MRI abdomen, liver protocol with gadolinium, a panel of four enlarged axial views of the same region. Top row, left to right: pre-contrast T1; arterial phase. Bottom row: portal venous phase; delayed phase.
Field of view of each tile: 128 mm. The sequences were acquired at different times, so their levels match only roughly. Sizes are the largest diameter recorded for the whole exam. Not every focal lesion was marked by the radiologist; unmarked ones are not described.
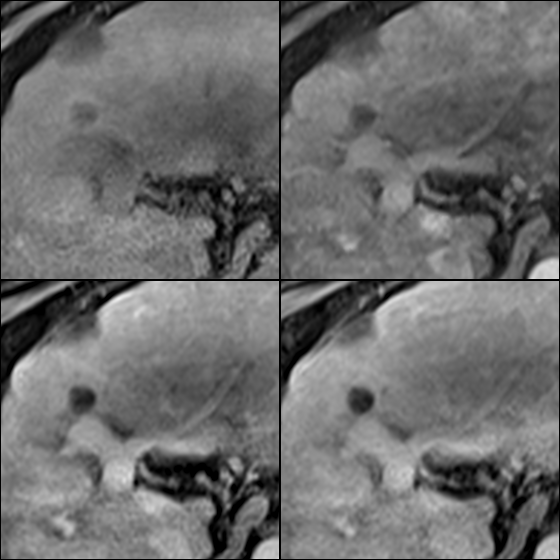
No HCC was found on this exam. Background: cirrhosis.